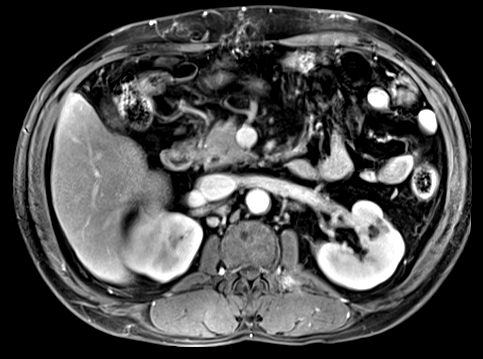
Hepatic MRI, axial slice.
Portal venous phase T1 with fat suppression.
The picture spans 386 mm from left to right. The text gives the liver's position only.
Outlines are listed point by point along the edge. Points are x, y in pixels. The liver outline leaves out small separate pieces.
Liver outline: (73, 96) (78, 96) (84, 102) (106, 133) (114, 137) (126, 139) (133, 144) (140, 151) (140, 155) (146, 168) (163, 176) (169, 185) (169, 196) (164, 203) (133, 200) (125, 203) (121, 208) (121, 217) (118, 226) (117, 256) (119, 264) (127, 274) (128, 278) (126, 280) (111, 280) (99, 275) (91, 269) (72, 244) (55, 201) (53, 180) (56, 148) (66, 109).